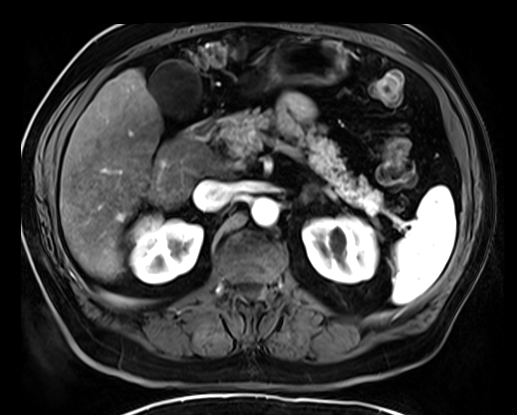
Hepatic MRI, transverse image.
Arterial phase T1 with fat suppression.
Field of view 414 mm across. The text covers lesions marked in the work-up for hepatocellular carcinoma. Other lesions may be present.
There is a 12 mm observation in segment 6. It is hyperenhancing in the arterial phase.
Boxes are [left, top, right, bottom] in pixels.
Position of the observation: [116, 212, 124, 222]. On the whole exam it was read as LR-5, definitely HCC. Diagnosed as hepatocellular carcinoma on imaging.